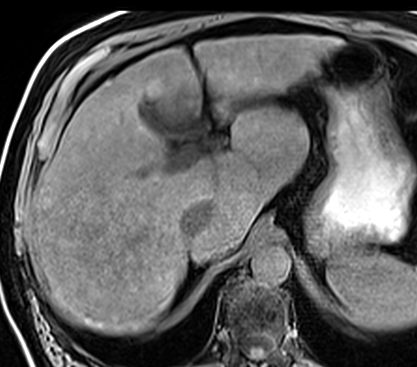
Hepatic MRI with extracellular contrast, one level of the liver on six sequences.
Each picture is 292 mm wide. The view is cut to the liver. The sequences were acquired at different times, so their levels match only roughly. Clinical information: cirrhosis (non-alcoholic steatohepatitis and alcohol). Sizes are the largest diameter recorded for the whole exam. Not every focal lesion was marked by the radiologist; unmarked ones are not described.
1. Fat-suppressed T1 before contrast. The 12 mm observation in segment 7 has no correlate on pre-contrast T1.
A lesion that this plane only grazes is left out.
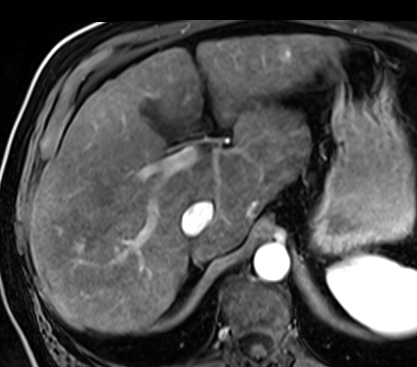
2. Fat-suppressed T1, arterial phase. The observation shows arterial phase hyperenhancement.
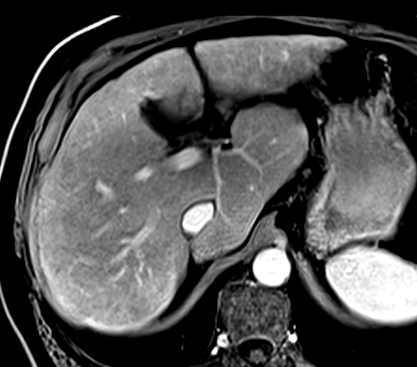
3. Fat-suppressed T1, portal venous phase. The observation is not visible in the portal venous phase.
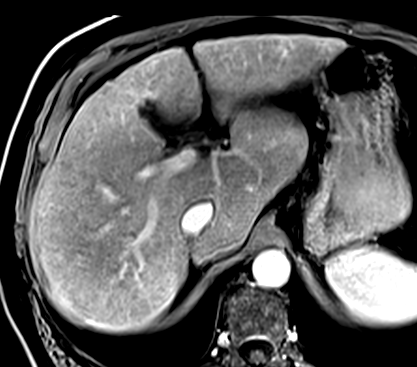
4. Fat-suppressed T1, delayed phase. The observation cannot be told from the liver in the delayed phase.
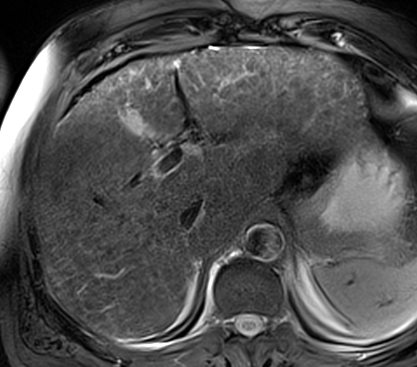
5. T2 with fat suppression. The observation cannot be told from the liver on T2.
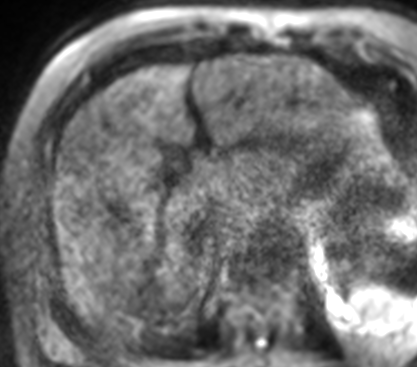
6. Diffusion-weighted, high b-value, b800. The observation is not visible on high b-value diffusion.
{"findings": "It is small, is seen only after contrast and enhances in the arterial phase without washout, which fits nodule-like arterial phase hyperenhancement (NAPH).", "impression": "12 mm segment 7 observation. Major LI-RADS features recorded: arterial phase hyperenhancement. LR-3, intermediate probability of malignancy. Recorded as a presumed dysplastic nodule; not diagnosed as HCC."}